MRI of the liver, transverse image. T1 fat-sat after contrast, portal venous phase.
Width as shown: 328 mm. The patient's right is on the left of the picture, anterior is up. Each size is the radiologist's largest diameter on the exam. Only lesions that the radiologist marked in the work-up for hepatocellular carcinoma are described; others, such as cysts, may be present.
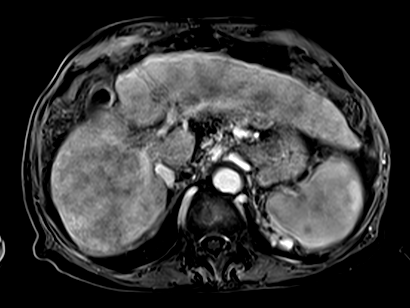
Description: This image shows an observation of 13 mm in segment 7. It stays brighter than the liver in the portal venous phase (no washout) and shows no capsule. This slice passes off its center.
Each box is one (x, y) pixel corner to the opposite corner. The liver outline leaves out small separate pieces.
IMPRESSION: Reading of the full exam: LR-5, definitely HCC. Biopsy: moderately differentiated hepatocellular carcinoma.
Bounding box of the liver: (54, 53) to (356, 249).